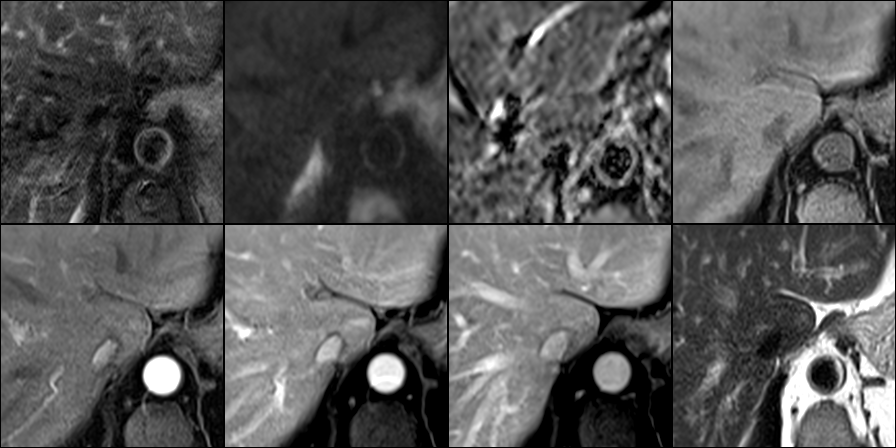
Hepatic MRI with extracellular contrast, eight enlarged views of one part of the liver in one picture.
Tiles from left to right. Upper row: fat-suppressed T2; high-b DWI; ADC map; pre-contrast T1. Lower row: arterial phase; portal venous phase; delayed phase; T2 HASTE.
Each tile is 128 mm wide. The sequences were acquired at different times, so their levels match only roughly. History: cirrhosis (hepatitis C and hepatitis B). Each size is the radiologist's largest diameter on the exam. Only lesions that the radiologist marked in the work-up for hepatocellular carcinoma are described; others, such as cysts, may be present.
Findings: This image shows a 1.4 cm segment I nodule. It has high signal on high b-value diffusion. It has a lower ADC than the liver. It is hyperenhancing in the arterial phase. It remains hyperintense to the liver in the portal venous phase without washout and has no enhancing capsule. It has nearly the same signal as the liver in the delayed phase. It has no correlate on T2 or on pre-contrast T1. These views pass off its widest part.
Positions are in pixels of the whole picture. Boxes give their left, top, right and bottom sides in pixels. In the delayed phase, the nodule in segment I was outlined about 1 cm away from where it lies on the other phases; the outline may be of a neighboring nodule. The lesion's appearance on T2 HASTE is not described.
On the ADC map tile, the nodule lies within left=576, top=93, right=596, bottom=106.
Summary: 1.4 cm nodule in segment I. Major features: arterial phase hyperenhancement and washout. LI-RADS LR-5. Diagnosed as hepatocellular carcinoma on imaging.